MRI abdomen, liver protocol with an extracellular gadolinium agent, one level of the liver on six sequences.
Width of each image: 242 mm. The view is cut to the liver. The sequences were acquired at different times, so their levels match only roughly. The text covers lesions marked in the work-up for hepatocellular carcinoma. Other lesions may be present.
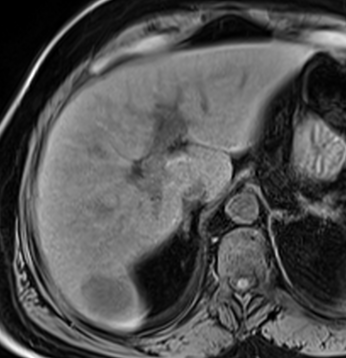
Image 1: Pre-contrast T1 with fat suppression. The 14 mm segment I lesion has no correlate on pre-contrast T1.
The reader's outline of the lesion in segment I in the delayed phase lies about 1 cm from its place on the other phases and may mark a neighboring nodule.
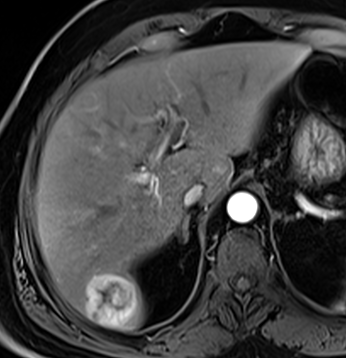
Image 2: T1 fat-sat after contrast, arterial phase. The lesion in segment I is hyperenhancing in the arterial phase.
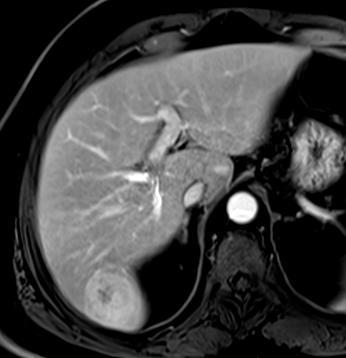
Image 3: Portal venous phase T1 with fat suppression. The lesion in segment I stays brighter than the liver in the portal venous phase (no washout) and shows no capsule.
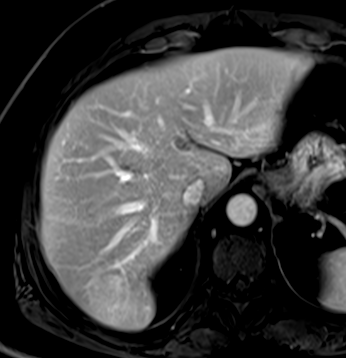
Image 4: Delayed phase T1 with fat suppression. The lesion in segment I has nearly the same signal as the liver in the delayed phase.
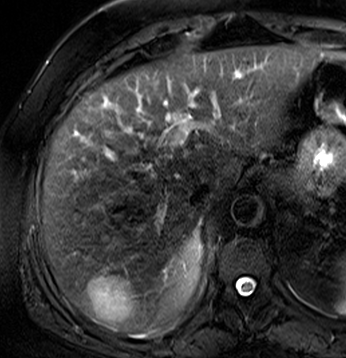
Image 5: T2 with fat suppression. The lesion in segment I has no correlate on T2.
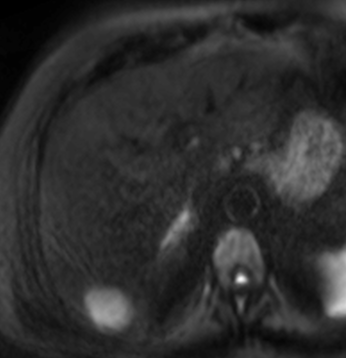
Image 6: Diffusion-weighted, high b-value, b600. The lesion in segment I is brighter than the liver on high b-value diffusion.
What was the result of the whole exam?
Lesion of 14 mm in segment I. LI-RADS LR-5. HCC by imaging criteria. Another marked finding is a 50 mm lesion in segments VI and VII (LR-5, HCC by imaging).